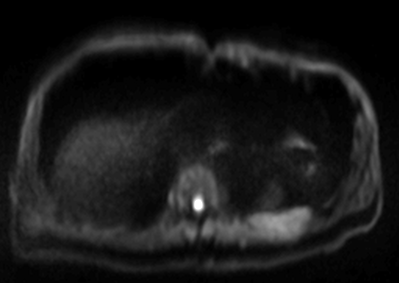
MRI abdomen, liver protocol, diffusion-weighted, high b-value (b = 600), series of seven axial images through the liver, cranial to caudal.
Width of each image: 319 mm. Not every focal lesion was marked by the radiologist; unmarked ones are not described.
1.
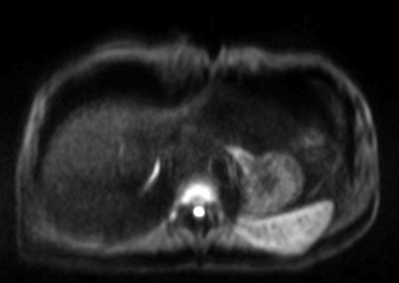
2.
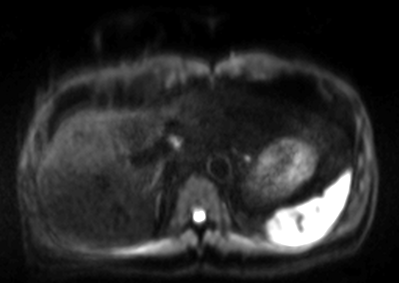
3.
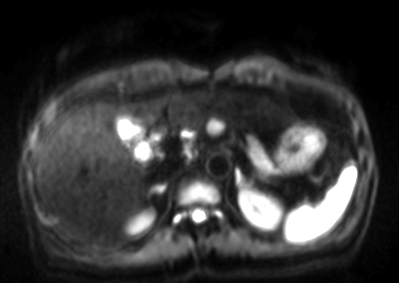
4. An 18 mm nodule in segment 3 is much brighter than the liver on high b-value diffusion.
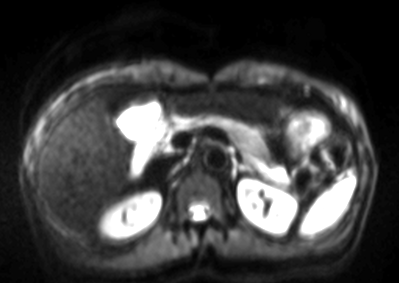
5.
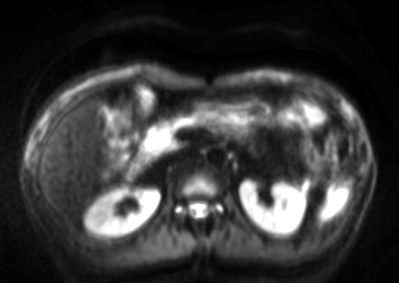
6.
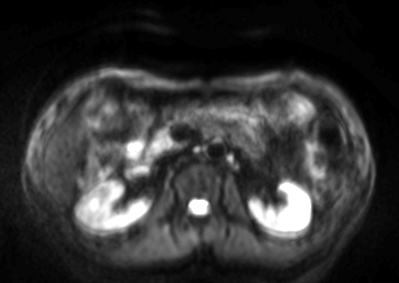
7.
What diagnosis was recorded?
Marked on the whole exam (one): 18 mm nodule in segment 3, LR-5, biopsy-proven HCC. Single tumor, very early stage by the Barcelona criteria. The liver is cirrhotic. The radiologist recorded mild cirrhotic distortion.